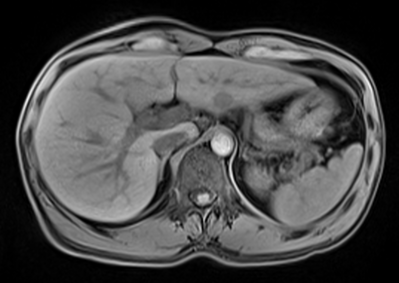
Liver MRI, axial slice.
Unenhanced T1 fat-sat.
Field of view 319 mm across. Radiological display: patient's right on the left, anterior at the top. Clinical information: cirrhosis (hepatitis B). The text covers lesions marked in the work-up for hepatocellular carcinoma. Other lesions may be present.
FINDINGS: An 18 mm segment III observation is seen. It is darker than the liver on pre-contrast T1.
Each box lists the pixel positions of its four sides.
Position of the observation: left=215, top=92, right=232, bottom=106.